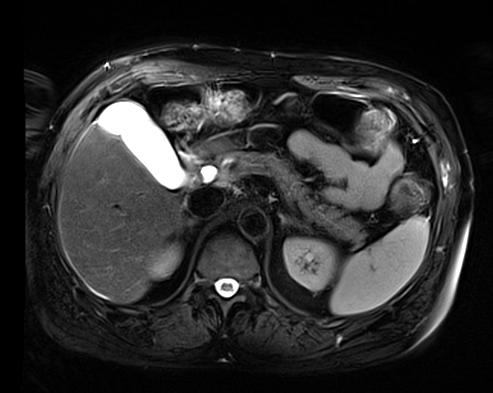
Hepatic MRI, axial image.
Fat-suppressed T2.
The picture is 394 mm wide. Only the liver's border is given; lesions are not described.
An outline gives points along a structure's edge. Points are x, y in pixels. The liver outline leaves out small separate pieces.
The liver's border passes through 93,127 102,135 110,136 119,141 137,164 142,167 166,193 177,195 177,210 175,212 174,222 168,231 158,238 146,259 146,275 148,277 146,291 141,297 132,302 119,302 94,288 73,262 60,233 59,211 64,179 67,175 73,156 79,149 80,143.